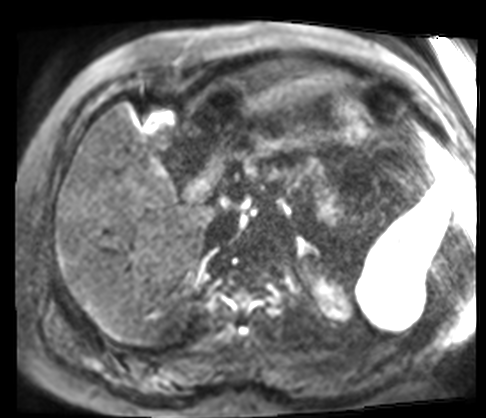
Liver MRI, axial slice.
Diffusion-weighted, high b-value (b = 800 s/mm²).
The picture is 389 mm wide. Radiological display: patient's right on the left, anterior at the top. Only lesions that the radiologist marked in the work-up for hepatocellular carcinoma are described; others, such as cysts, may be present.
IMPRESSION: No HCC was found on this exam. Chronic liver disease without cirrhosis.